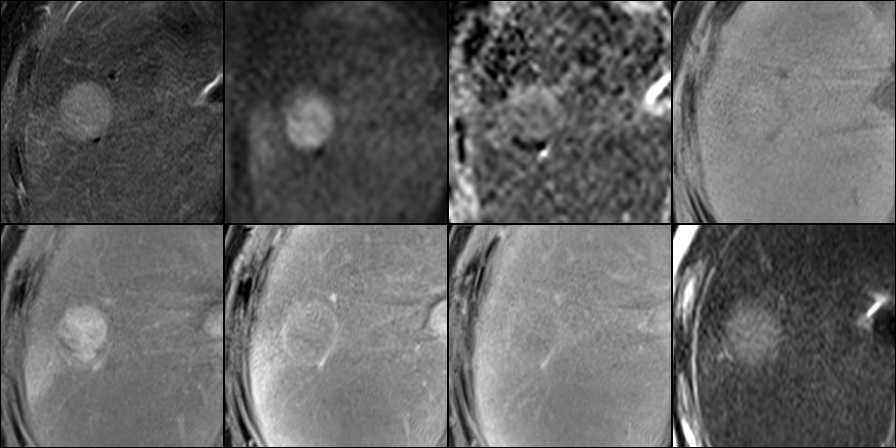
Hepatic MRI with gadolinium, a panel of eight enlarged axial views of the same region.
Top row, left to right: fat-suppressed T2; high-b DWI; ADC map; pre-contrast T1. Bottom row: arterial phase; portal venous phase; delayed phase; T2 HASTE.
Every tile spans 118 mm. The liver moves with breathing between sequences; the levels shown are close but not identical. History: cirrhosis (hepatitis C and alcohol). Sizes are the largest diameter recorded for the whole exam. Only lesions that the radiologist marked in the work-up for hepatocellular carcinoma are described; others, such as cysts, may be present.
Description: There is an observation of 37 mm in segment VIII. It is brighter than the liver on T2. It has a higher ADC than the liver. It has nearly the same signal as the liver on pre-contrast T1. It enhances more than the liver in the arterial phase. It is about isointense to the liver in the portal venous phase and has an enhancing capsule. It shows subtle washout in the delayed phase.
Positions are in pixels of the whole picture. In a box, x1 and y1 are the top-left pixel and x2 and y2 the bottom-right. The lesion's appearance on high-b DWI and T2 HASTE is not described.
On the pre-contrast T1 tile, the observation lies within x1=731 y1=83 x2=781 y2=135. Position of the observation on the arterial phase tile: x1=61 y1=309 x2=106 y2=359.
IMPRESSION: 37 mm segment VIII observation. Major LI-RADS features recorded: arterial phase hyperenhancement, washout and an enhancing capsule. LR-5, definitely HCC. Biopsy: moderately differentiated hepatocellular carcinoma.